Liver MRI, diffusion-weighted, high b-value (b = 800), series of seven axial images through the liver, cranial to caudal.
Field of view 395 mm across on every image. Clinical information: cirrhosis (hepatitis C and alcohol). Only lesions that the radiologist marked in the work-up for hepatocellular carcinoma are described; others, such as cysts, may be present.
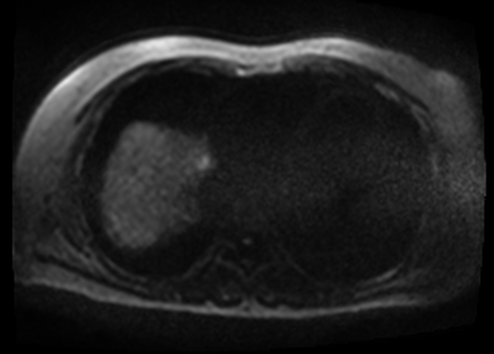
Image 1 of 7: A lesion of 1.2 cm in segment 4 is hyperintense on high b-value diffusion.
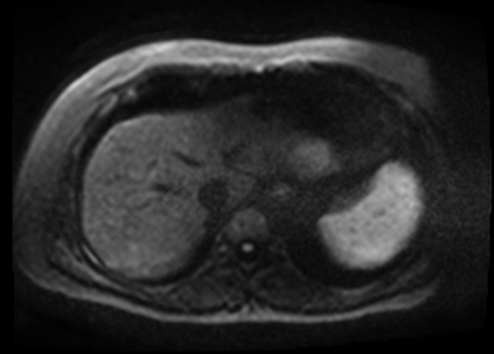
Image 2 of 7: A 3.7 cm segment 2 lesion is brighter than the liver on high b-value diffusion.
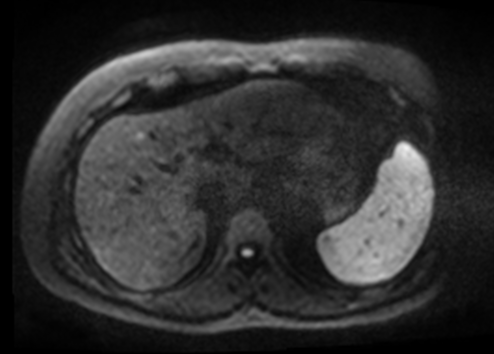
Image 3 of 7: A 9 mm lesion in segment 8 has high signal on high b-value diffusion.
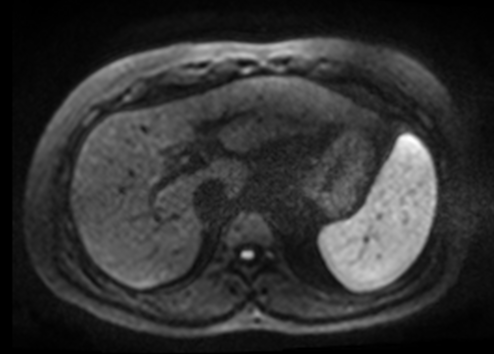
Image 4 of 7
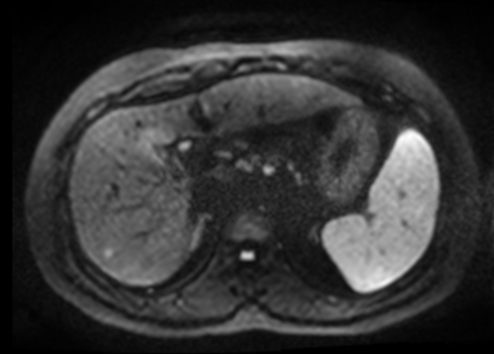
Image 5 of 7: A 6 mm segment 6 lesion has high signal on high b-value diffusion.
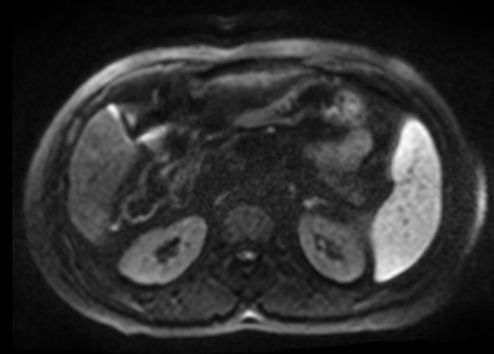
Image 6 of 7: A lesion of 1.2 cm in segment 5 has high signal on high b-value diffusion.
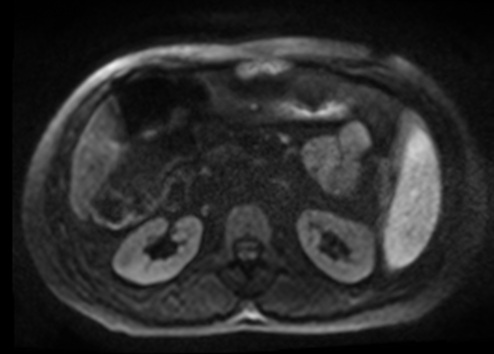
Image 7 of 7
Impression: Marked on the whole exam (five): 6 mm segment 6 lesion, LR-4, presumed dysplastic nodule; 1.2 cm segment 4 lesion, LR-4, presumed dysplastic nodule; 9 mm lesion in segment 8, LR-4, presumed dysplastic nodule; 1.2 cm segment 5 lesion, LR-5, HCC by imaging; 3.7 cm segment 2 lesion, LR-5, HCC by imaging. Recorded pattern: multiple tumors; Barcelona criteria: beyond early stage. Background liver as recorded for the exam: mild cirrhotic distortion and varices as a sign of portal hypertension.